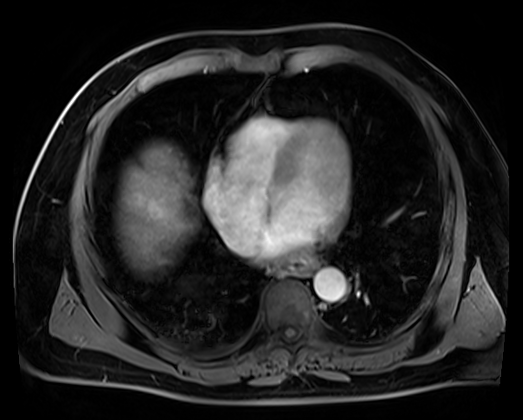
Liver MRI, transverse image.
Arterial phase T1 with fat suppression.
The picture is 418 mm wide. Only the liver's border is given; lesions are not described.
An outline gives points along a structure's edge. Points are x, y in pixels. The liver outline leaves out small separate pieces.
The liver's border passes through 152,148 157,148 166,152 174,164 176,176 175,235 166,258 160,266 155,268 146,268 136,258 129,246 126,232 125,188 128,179 128,172 130,170 135,170 147,177 151,175 145,166 145,155 147,151.